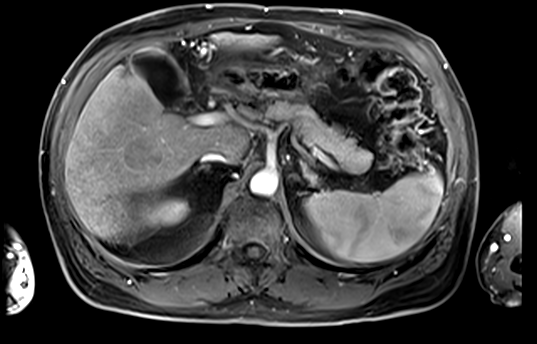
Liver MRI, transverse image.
Fat-suppressed T1, portal venous phase.
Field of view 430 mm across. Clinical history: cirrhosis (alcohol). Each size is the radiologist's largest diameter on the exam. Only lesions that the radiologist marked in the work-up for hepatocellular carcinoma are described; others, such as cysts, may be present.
Description: This image shows an observation of 34 mm in segment V. It shows washout in the portal venous phase. An enhancing capsule in the portal venous phase was recorded for this lesion.